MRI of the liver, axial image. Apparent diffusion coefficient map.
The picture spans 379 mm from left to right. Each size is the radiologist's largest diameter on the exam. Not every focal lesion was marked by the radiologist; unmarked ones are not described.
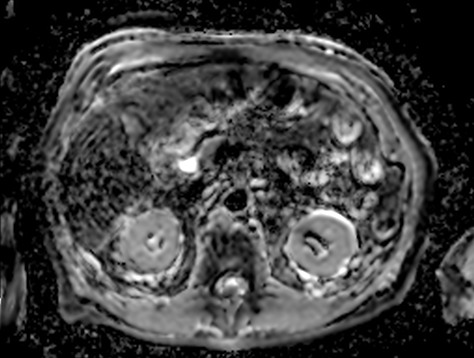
{"impression": "No hepatocellular carcinoma was diagnosed in this patient. Known cirrhosis."}